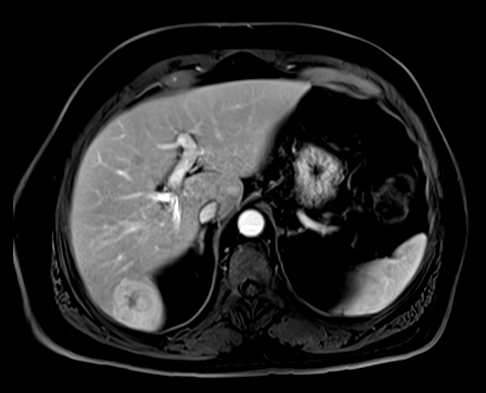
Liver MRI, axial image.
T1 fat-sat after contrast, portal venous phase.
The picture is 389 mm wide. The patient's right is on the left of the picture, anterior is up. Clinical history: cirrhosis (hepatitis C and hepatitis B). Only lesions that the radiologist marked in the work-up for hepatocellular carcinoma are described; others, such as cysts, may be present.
Findings: There is a 50 mm lesion in segments 6 and 7. It stays brighter than the liver in the portal venous phase (no washout). The radiologist also recorded an enhancing capsule in the portal venous phase. There is a 14 mm segment 1 lesion. It shows no washout in the portal venous phase and has no enhancing capsule. It is cut away from its widest part here.
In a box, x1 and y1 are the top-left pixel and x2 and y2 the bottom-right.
Bounding box of the lesion in segments 6 and 7: x1=112 y1=280 x2=160 y2=330. The lesion in segment 1 lies within x1=227 y1=188 x2=238 y2=193.
Summary: Whole exam. The lesion in segments 6 and 7: LR-5, HCC by imaging. The lesion in segment 1: LR-5, HCC by imaging.